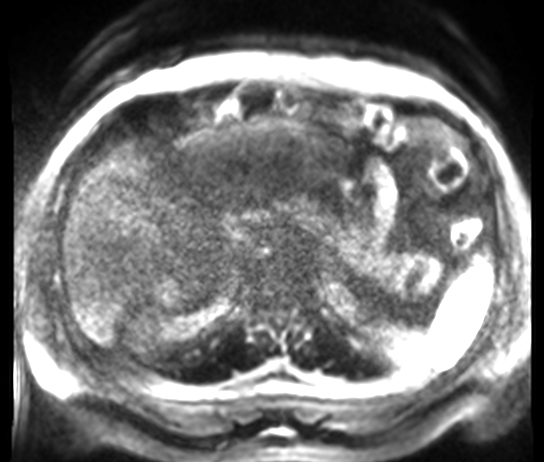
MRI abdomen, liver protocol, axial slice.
Diffusion-weighted, high b-value, b800.
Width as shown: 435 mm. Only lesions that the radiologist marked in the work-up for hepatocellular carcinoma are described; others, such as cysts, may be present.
Description: Lesion of 3.2 cm in segment 6. It is brighter than the liver on high b-value diffusion. It is cut away from its widest part here.
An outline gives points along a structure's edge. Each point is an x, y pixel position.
Outline of the lesion: 171,279 179,285 179,289 177,291 177,297 173,303 165,304 158,295 158,287 164,281.
Conclusion: On the whole exam it was read as LI-RADS category LR-5 (definitely HCC). Diagnosed as hepatocellular carcinoma on imaging.